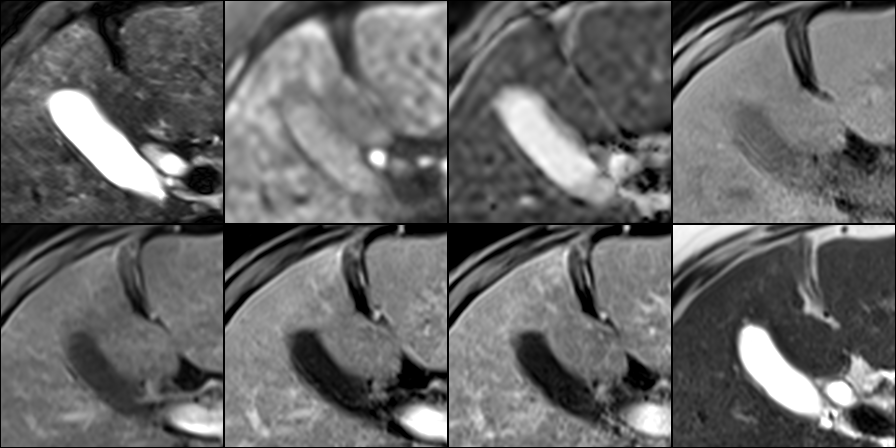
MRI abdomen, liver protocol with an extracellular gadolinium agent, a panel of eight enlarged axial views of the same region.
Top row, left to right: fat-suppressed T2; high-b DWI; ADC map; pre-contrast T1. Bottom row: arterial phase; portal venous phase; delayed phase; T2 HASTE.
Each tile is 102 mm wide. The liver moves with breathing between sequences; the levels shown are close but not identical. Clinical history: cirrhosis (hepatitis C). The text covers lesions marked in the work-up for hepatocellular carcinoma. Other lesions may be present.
- Impression: This patient had no HCC.